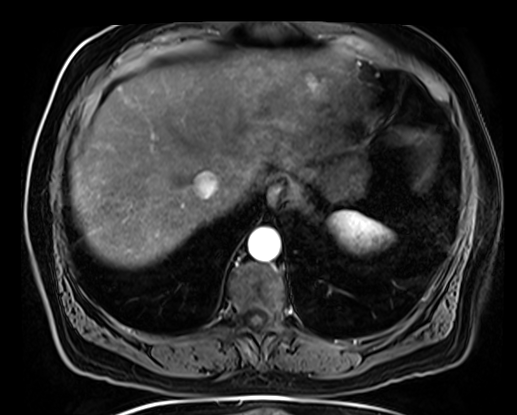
MRI of the liver, transverse image.
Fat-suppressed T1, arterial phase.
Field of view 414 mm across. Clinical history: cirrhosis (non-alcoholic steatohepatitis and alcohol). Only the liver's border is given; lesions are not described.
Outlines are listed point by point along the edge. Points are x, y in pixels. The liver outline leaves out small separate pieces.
The liver's border passes through 240,54 308,56 314,59 333,60 336,62 344,74 348,86 341,97 341,105 344,116 345,131 350,140 353,151 327,157 322,157 320,155 307,157 302,162 304,167 313,169 322,168 322,171 315,178 310,177 304,172 288,167 276,159 264,157 258,164 238,203 232,209 219,215 203,218 192,225 181,237 149,261 145,263 121,263 102,253 92,243 82,227 74,204 76,163 97,115 119,88 144,73 164,67 207,64 225,60.